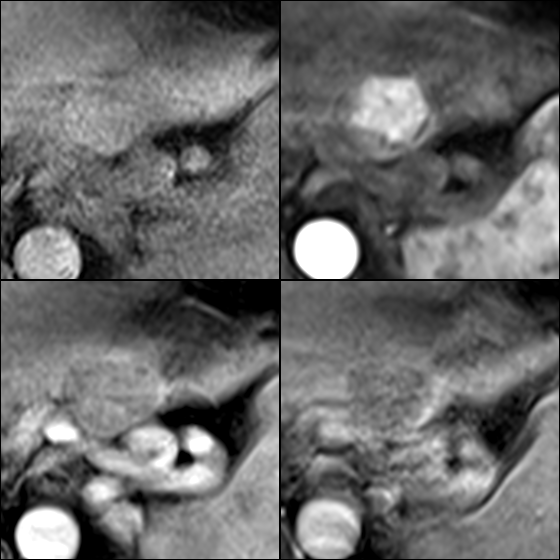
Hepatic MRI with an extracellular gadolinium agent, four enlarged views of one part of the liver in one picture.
Tiles from left to right. Upper row: pre-contrast T1; arterial phase. Lower row: portal venous phase; delayed phase.
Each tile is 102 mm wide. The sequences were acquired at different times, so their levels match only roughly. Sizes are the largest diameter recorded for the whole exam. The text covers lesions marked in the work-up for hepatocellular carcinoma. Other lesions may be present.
- Findings: A 3.7 cm segment 2 mass is seen. It is about isointense to the liver on pre-contrast T1. It shows arterial phase hyperenhancement. It is brighter than the liver in the portal venous phase and has no enhancing capsule. It is partly darker than the liver in the delayed phase (subtle washout).
- Impression: Mass of 3.7 cm in segment 2. Major LI-RADS features recorded: arterial phase hyperenhancement and washout. LR-5, definitely HCC. Diagnosed as hepatocellular carcinoma on imaging.